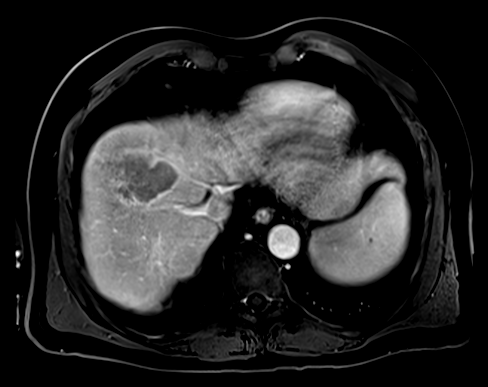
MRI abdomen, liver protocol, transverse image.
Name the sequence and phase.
Fat-suppressed T1, delayed phase.
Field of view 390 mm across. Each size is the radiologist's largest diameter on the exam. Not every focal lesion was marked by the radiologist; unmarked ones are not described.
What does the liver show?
This image shows a lesion of 70 mm in segment VIII. It washes out in the delayed phase and is bordered by an enhancing capsule.
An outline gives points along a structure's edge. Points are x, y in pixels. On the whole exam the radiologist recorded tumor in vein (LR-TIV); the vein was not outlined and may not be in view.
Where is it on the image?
The outline of the lesion runs through 144,147 158,150 172,163 178,172 177,183 164,196 150,204 122,201 107,181 99,175 93,162 106,154.
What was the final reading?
Recorded as hepatocellular carcinoma.